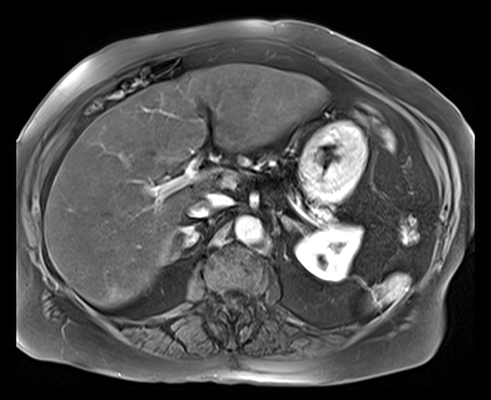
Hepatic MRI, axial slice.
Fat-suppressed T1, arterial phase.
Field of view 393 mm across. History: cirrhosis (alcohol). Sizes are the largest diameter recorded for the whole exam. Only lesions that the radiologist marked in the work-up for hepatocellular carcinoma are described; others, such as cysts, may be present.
FINDINGS: This image shows a 1.6 cm segment 7 observation. It is hyperenhancing in the arterial phase. This slice passes off its center.